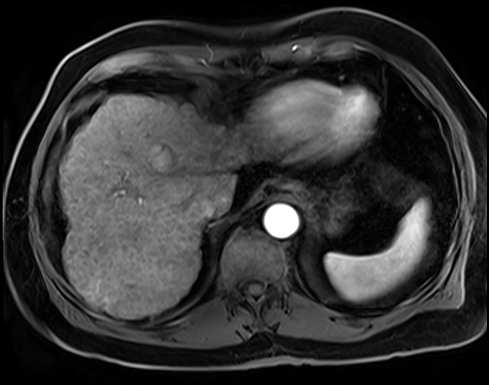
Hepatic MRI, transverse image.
Arterial phase T1 with fat suppression.
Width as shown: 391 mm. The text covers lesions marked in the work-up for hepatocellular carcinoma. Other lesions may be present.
31 mm mass in segment IV. It is brighter than the liver in the arterial phase.
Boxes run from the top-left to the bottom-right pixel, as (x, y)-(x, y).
The mass lies within (148, 141)-(180, 173). On the whole exam it was read as LI-RADS category LR-5 (definitely HCC). Diagnosed as hepatocellular carcinoma on imaging.